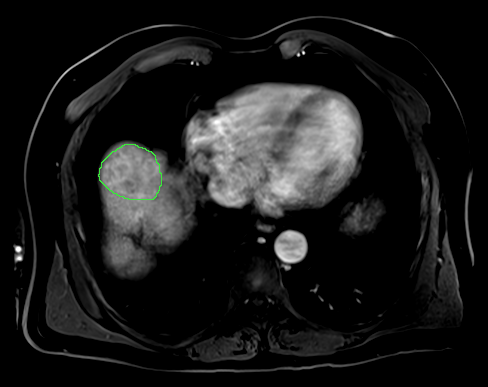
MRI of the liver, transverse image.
T1 fat-sat after contrast, delayed phase.
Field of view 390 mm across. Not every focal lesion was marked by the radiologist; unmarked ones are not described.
Findings: A 70 mm segment VIII lesion is seen. It has nearly the same signal as the liver in the delayed phase. It is cut away from its widest part here. The radiologist also recorded an enhancing capsule in the delayed phase. Washout in the delayed phase was recorded for this lesion and is subtle at most on this image.
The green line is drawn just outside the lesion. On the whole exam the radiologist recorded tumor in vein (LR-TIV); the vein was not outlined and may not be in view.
Summary: Recorded diagnosis: HCC.